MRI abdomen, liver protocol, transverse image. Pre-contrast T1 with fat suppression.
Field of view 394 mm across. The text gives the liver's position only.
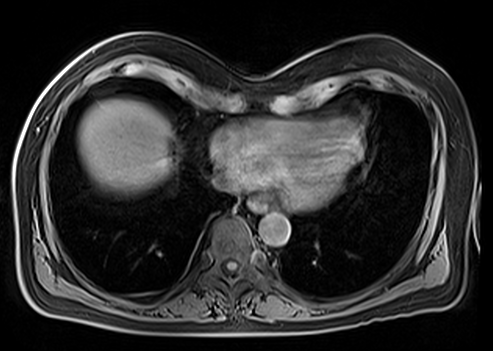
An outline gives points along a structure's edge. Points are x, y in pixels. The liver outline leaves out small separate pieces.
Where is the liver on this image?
The liver's border passes through (107, 105) (135, 105) (137, 107) (143, 107) (154, 113) (173, 138) (179, 165) (168, 173) (134, 189) (116, 189) (105, 185) (93, 173) (86, 160) (85, 133) (86, 123) (89, 117) (96, 110).